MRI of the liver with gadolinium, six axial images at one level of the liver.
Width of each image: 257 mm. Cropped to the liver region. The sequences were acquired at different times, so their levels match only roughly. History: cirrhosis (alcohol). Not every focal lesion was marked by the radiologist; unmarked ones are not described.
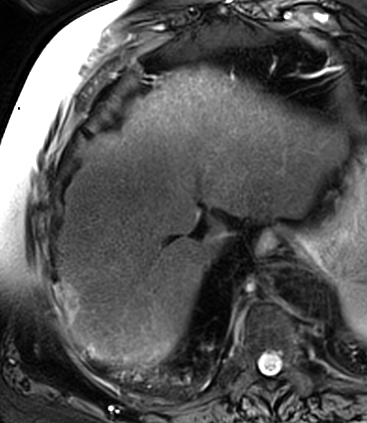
Image 1: T2 with fat suppression.
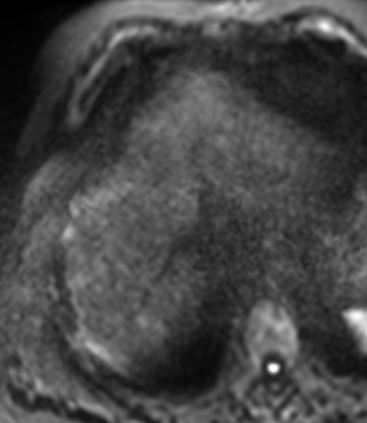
Image 2: DWI at high b-value (b = 800).
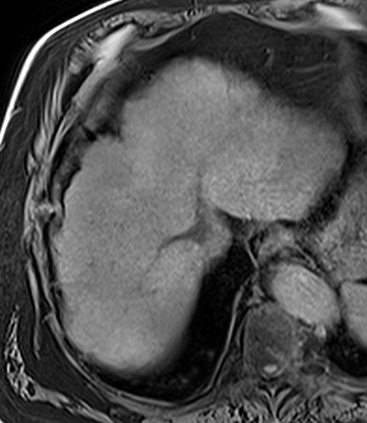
Image 3: Pre-contrast T1 with fat suppression.
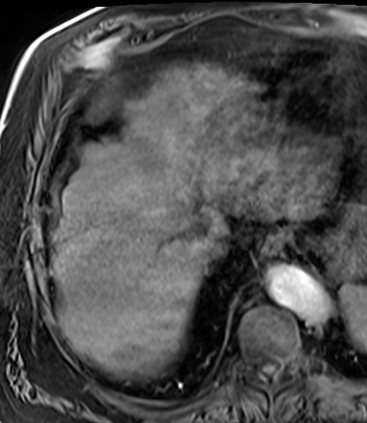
Image 4: Arterial phase T1 with fat suppression.
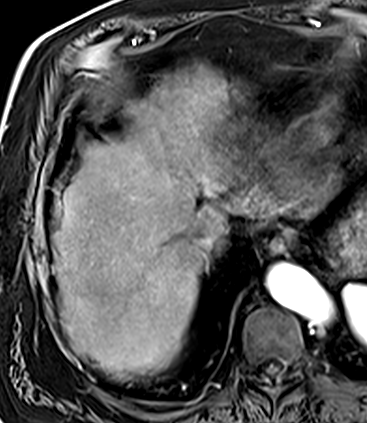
Image 5: T1 fat-sat after contrast, portal venous phase.
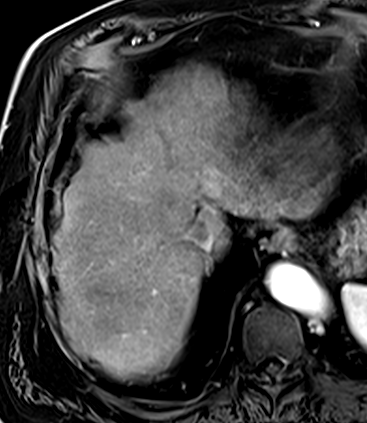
Image 6: T1 fat-sat after contrast, delayed phase.
This patient had no HCC.